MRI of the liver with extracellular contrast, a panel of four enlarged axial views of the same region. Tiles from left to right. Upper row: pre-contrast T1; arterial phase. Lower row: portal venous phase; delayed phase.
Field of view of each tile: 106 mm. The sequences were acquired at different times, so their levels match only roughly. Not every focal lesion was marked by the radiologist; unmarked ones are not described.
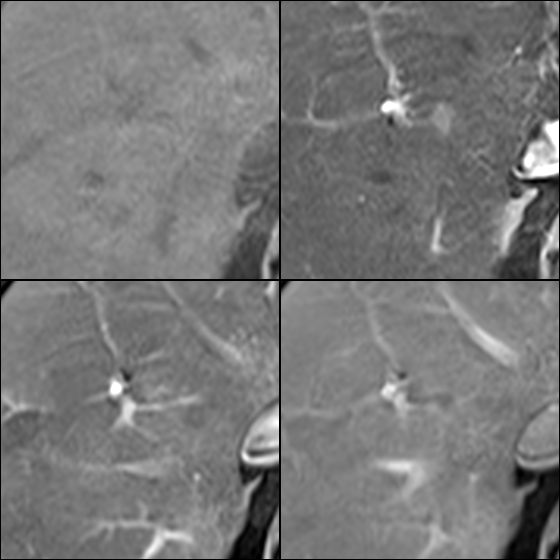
Reading: This image shows a 13 mm lesion in segment 8. It has nearly the same signal as the liver on pre-contrast T1. It shows arterial phase hyperenhancement. It is about isointense to the liver in the portal venous phase and has an enhancing capsule. It is darker than the liver in the delayed phase (washout). It is cut away from its widest part on these views.
Conclusion: 13 mm lesion in segment 8. Further features on the exam: fat in the lesion. LI-RADS category LR-5 (definitely HCC). HCC by imaging criteria. Another marked finding is a 12 mm segment 6 lesion (LR-5, HCC by imaging).